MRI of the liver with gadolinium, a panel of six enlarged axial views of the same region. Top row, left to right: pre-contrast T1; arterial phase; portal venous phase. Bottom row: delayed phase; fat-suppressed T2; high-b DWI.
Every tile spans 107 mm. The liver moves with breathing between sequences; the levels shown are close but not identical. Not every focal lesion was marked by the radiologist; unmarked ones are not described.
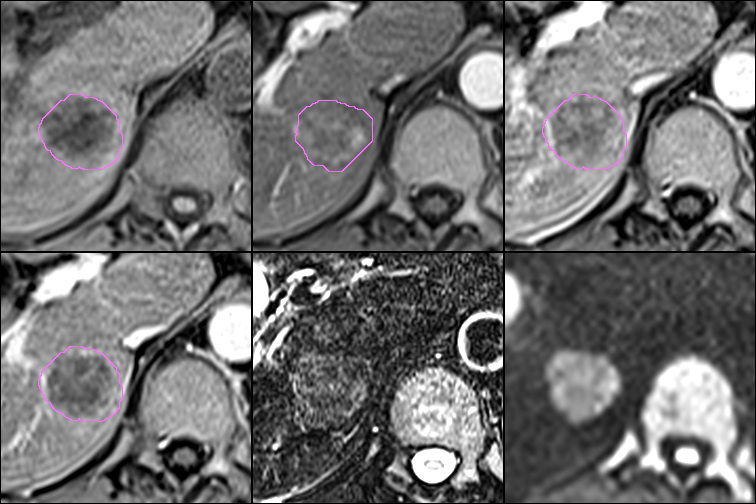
There is a 35 mm segment 7 lesion. It is darker than the liver on pre-contrast T1. It is hyperenhancing in the arterial phase. It is darker than the liver in the portal venous phase (washout). It is darker than the liver in the delayed phase (washout) and has an enhancing capsule.
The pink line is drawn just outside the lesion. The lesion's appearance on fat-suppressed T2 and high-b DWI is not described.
Major features: arterial phase hyperenhancement, washout and an enhancing capsule. Also recorded: fat in the lesion. LI-RADS category LR-5 (definitely HCC). Biopsy: well differentiated hepatocellular carcinoma.